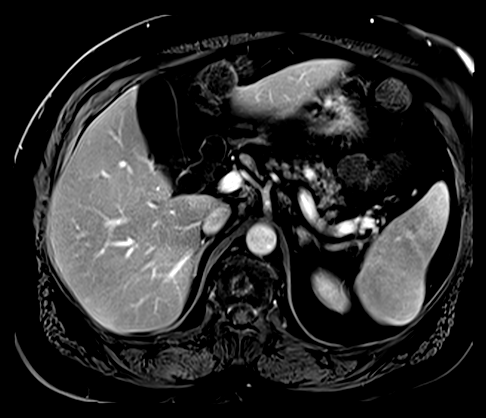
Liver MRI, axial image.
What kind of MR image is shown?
Portal venous phase T1 with fat suppression.
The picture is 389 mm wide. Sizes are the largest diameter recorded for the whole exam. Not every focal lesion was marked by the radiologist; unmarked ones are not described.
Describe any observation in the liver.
No HCC was found on this exam. Chronic liver disease without cirrhosis.